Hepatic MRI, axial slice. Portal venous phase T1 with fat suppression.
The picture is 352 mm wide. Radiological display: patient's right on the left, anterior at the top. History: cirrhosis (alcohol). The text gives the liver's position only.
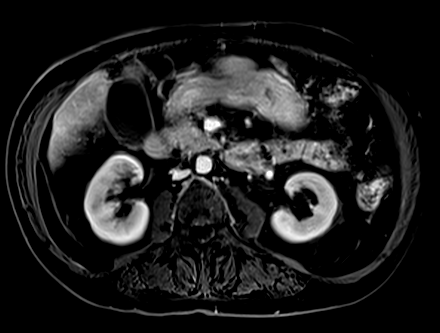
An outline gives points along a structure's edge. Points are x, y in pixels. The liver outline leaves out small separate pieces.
The outline of the liver runs through 101,72 105,81 105,91 101,107 91,122 86,126 83,126 80,130 74,141 74,151 69,151 64,154 57,165 52,165 50,157 50,141 53,136 54,120 58,111 83,84 96,77. Another part of it: 225,59 249,59 254,62 254,65 229,73 224,70 221,62 221,60.